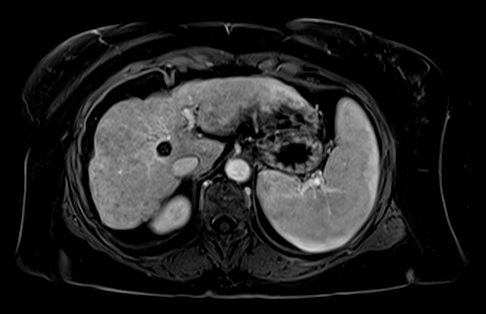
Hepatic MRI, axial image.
T1 fat-sat after contrast, portal venous phase.
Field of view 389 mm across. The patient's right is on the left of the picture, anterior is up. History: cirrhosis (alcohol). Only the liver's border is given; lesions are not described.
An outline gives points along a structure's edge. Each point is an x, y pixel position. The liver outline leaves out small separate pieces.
Liver outline: 243,80 277,81 283,87 292,90 300,98 297,101 280,100 270,106 251,107 241,112 229,126 221,129 209,129 200,123 191,122 186,132 190,138 196,141 204,139 221,144 217,154 208,166 199,174 194,175 193,173 201,165 200,157 196,153 188,153 175,159 168,166 168,172 178,181 169,192 156,199 148,211 132,226 108,223 104,219 102,211 96,205 90,182 90,168 98,154 98,132 106,115 123,102 131,99 145,102 154,96 171,96 191,83 199,81 222,83 224,81.